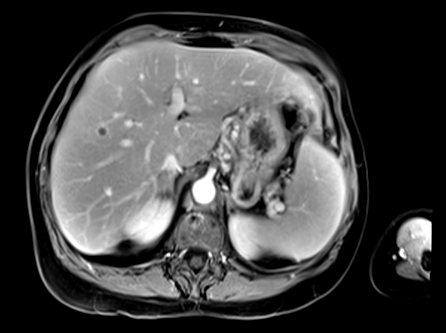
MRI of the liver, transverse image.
Delayed phase T1 with fat suppression.
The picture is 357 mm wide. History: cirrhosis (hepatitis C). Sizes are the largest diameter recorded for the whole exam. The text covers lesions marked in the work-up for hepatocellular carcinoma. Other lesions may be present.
This image shows a 1.2 cm segment VIII lesion. It is darker than the liver in the delayed phase. The radiologist also recorded an enhancing capsule in the delayed phase.
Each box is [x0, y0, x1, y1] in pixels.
The lesion lies within [96, 126, 108, 137]. Reading of the full exam: LI-RADS category LR-4 (probably HCC). Tissue diagnosis: moderately differentiated HCC.